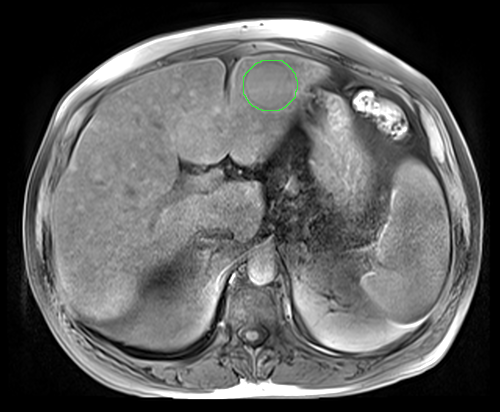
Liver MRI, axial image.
Unenhanced T1 fat-sat.
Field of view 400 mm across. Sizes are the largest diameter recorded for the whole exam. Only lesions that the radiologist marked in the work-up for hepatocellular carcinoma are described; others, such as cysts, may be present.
FINDINGS: This image shows a 42 mm segment III lesion. It has nearly the same signal as the liver on pre-contrast T1.
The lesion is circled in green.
IMPRESSION: With all sequences, the radiologist's category is LI-RADS category LR-5 (definitely HCC). Diagnosed as hepatocellular carcinoma on imaging.